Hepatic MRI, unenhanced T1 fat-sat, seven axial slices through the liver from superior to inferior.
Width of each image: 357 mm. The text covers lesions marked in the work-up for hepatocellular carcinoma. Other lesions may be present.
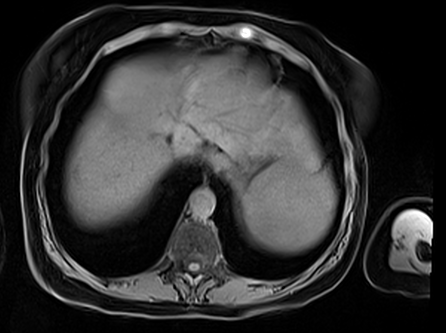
(1/7)
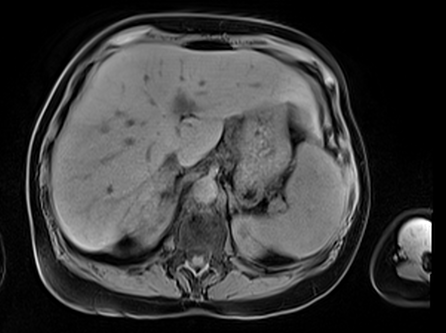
(2/7) A 12 mm segment 8 lesion has low signal on pre-contrast T1.
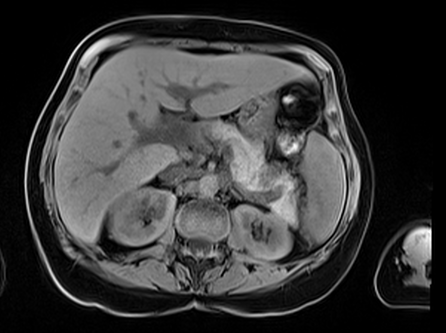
(3/7)
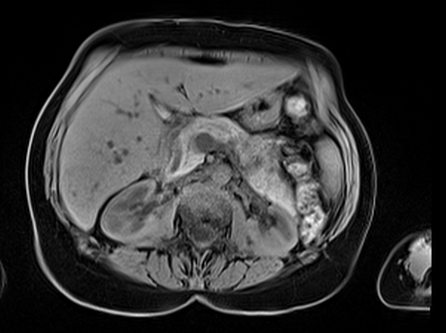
(4/7)
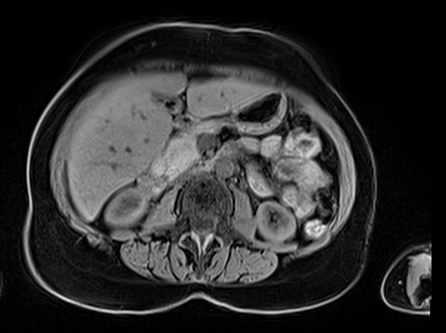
(5/7)
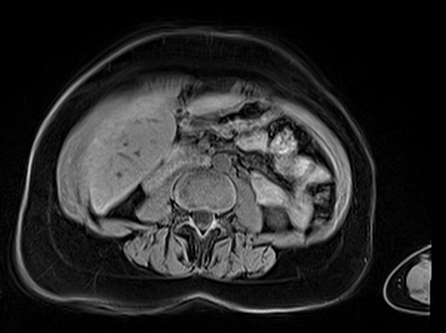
(6/7)
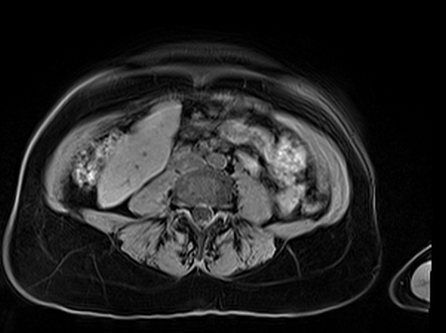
(7/7)
Marked on the whole exam (one): 12 mm segment 8 lesion, LR-4, biopsy-proven HCC. Single tumor, very early stage by the Barcelona criteria. Background: cirrhosis. Background liver as recorded for the exam: mild cirrhotic distortion and varices as a sign of portal hypertension.